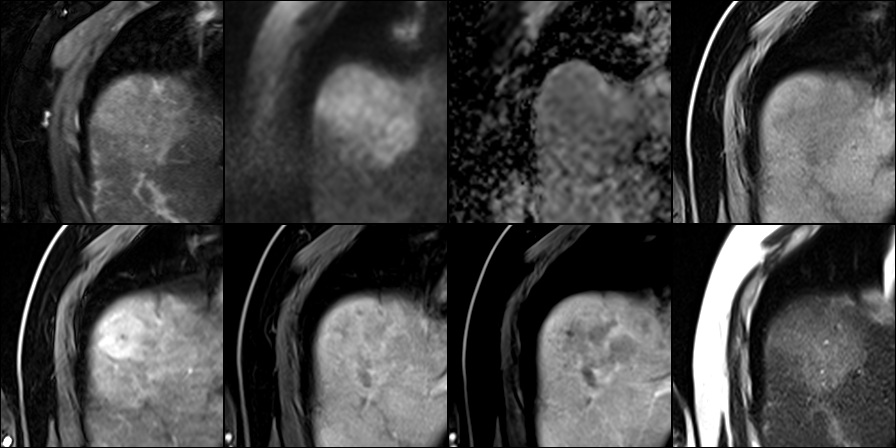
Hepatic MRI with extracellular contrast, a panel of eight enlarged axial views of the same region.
Tiles from left to right. Upper row: fat-suppressed T2; high-b DWI; ADC map; pre-contrast T1. Lower row: arterial phase; portal venous phase; delayed phase; T2 HASTE.
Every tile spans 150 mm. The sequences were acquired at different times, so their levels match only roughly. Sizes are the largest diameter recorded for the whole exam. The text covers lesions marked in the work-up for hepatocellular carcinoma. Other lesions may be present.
FINDINGS: This image shows an observation of 70 mm in segment 8. It has high signal on T2. It has high signal on high b-value diffusion. It can be seen on the ADC map. It is darker than the liver on pre-contrast T1. It shows arterial phase hyperenhancement. It is about isointense to the liver in the portal venous phase. It is darker than the liver in the delayed phase (washout) and has an enhancing capsule.
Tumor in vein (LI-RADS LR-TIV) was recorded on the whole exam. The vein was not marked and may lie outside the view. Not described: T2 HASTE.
Summary: Observation of 70 mm in segment 8. Also recorded: mosaic architecture, blood products in the lesion and necrosis. Recorded as hepatocellular carcinoma.